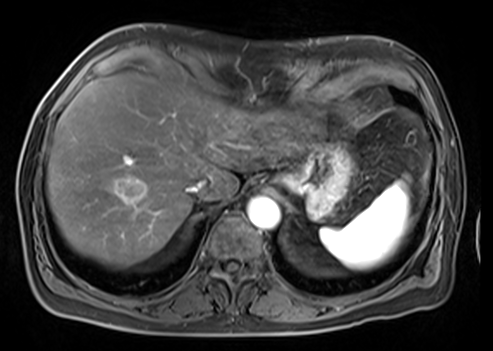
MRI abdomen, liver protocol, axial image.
Arterial phase T1 with fat suppression.
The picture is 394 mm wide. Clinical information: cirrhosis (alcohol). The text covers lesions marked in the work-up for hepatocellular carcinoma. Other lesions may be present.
Reading: There is a 30 mm lesion in segment VII. It enhances more than the liver in the arterial phase.
Conclusion: On the whole exam it was read as LR-5 (definitely HCC). Biopsy showed poorly differentiated hepatocellular carcinoma.